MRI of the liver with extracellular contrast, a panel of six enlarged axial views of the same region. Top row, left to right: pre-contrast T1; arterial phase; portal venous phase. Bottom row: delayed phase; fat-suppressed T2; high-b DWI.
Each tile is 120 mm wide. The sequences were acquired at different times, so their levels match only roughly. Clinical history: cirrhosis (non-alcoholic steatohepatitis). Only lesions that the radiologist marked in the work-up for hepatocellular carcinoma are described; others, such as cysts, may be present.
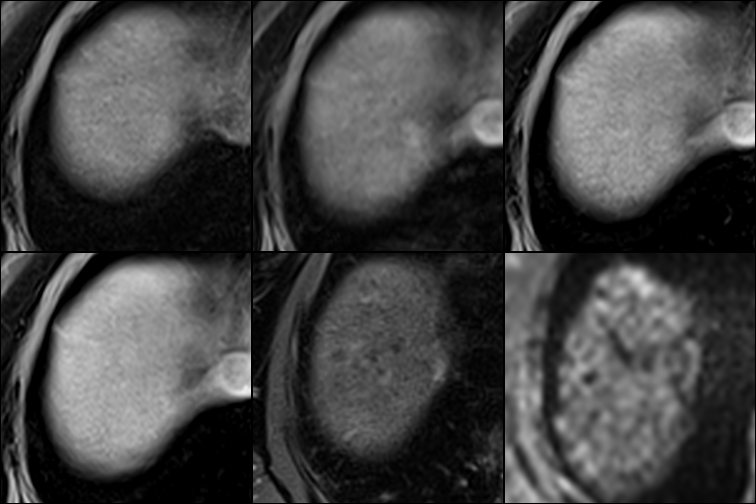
Findings: There is a 1.3 cm segment 8 nodule. It is hyperenhancing in the arterial phase. It cannot be told from the liver on pre-contrast T1, in the portal venous phase, in the delayed phase or on T2. Seen only after contrast and without washout or capsule, it fits nodule-like arterial phase hyperenhancement (NAPH).
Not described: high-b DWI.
Impression: Nodule of 1.3 cm in segment 8. Major features: arterial phase hyperenhancement. LR-3 (intermediate probability of malignancy). The radiologist's working diagnosis was a dysplastic nodule.